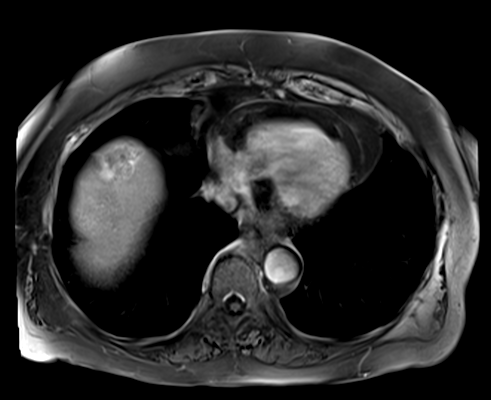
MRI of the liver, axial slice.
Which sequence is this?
T1 fat-sat after contrast, delayed phase.
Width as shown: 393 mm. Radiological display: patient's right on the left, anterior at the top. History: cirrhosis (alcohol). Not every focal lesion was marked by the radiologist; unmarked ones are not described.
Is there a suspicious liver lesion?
5.7 cm mass in segment 8. It is about isointense to the liver in the delayed phase. It is cut away from its widest part here. An enhancing capsule in the delayed phase was recorded for this lesion. Washout in the delayed phase was recorded for this lesion and is subtle at most on this image.
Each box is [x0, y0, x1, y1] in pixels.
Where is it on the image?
Bounding box of the mass: [96, 141, 143, 180].